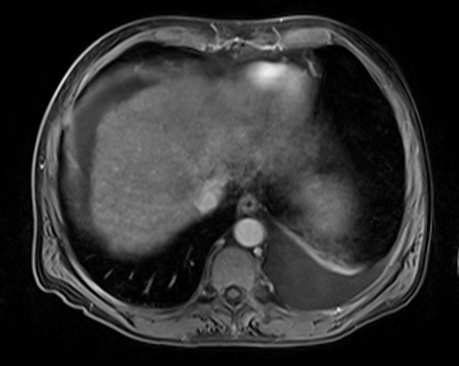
Liver MRI, axial image.
Arterial phase T1 with fat suppression.
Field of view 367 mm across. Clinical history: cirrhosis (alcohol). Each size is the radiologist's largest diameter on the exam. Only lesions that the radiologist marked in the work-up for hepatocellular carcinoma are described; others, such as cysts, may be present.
An observation of 28 mm in segment 8 is seen. It is darker than the liver in the arterial phase. It is cut away from its widest part here. Arterial phase hyperenhancement was recorded for this lesion but is not obvious on this image.
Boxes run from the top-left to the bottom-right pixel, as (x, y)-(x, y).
Position of the observation: (175, 176)-(195, 201). On the whole exam it was read as LR-5 (definitely HCC). Biopsy: hepatocellular carcinoma.